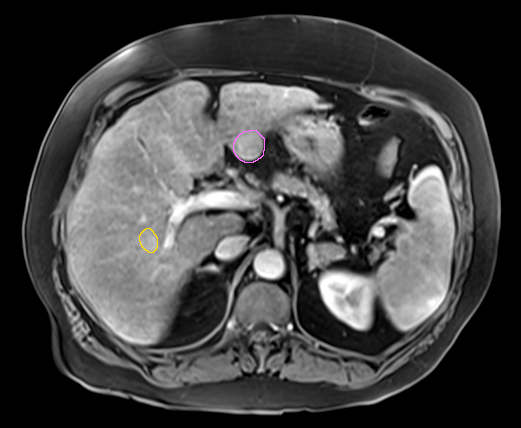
Liver MRI, transverse image.
Fat-suppressed T1, portal venous phase.
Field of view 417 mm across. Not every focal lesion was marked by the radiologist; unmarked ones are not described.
A 17 mm lesion in segment VI is seen. It is brighter than the liver in the portal venous phase. An enhancing capsule in the portal venous phase was recorded for this lesion. Washout in the portal venous phase was recorded for this lesion but is not obvious on this image. A 25 mm segment III lesion is seen. It is brighter than the liver in the portal venous phase. An enhancing capsule in the portal venous phase was recorded for this lesion. Washout in the portal venous phase was recorded for this lesion but is not obvious on this image.
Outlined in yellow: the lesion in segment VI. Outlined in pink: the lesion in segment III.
Whole exam. The lesion in segment VI: LR-5, HCC by imaging. The lesion in segment III: LR-5, HCC by imaging.